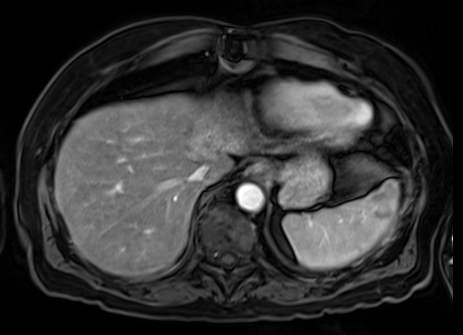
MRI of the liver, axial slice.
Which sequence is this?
Fat-suppressed T1, arterial phase.
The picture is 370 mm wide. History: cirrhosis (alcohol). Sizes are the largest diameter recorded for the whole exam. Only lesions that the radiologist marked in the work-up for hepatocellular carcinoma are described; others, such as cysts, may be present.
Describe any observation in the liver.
A lesion in segments II and IV is seen. It is hyperenhancing in the arterial phase. It is cut away from its widest part here.
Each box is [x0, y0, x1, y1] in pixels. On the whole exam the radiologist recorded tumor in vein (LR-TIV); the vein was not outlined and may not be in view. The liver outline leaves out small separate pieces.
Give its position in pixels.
Bounding box of the lesion: [189, 126, 223, 157].
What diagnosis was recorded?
Tissue diagnosis: well differentiated HCC.
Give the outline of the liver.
The liver lies within [52, 96, 255, 275].